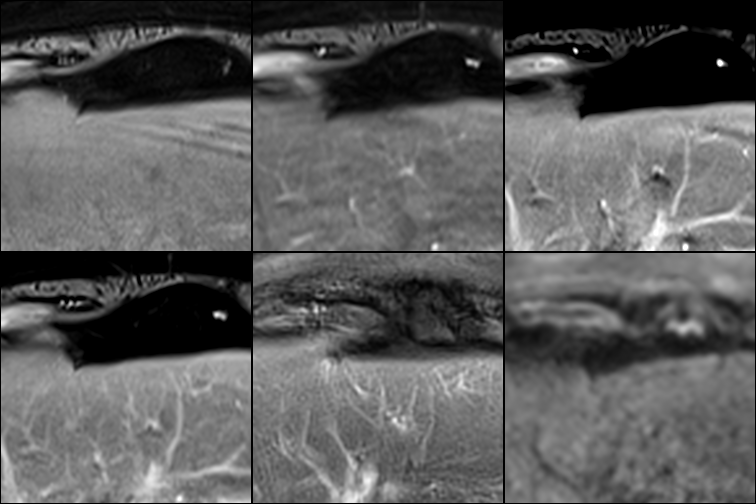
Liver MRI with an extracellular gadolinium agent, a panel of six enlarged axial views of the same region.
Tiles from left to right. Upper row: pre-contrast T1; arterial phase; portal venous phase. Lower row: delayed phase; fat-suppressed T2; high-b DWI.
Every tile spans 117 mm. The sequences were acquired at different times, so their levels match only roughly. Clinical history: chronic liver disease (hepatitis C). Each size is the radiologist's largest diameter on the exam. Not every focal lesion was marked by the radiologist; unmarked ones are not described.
No HCC was found on this exam.